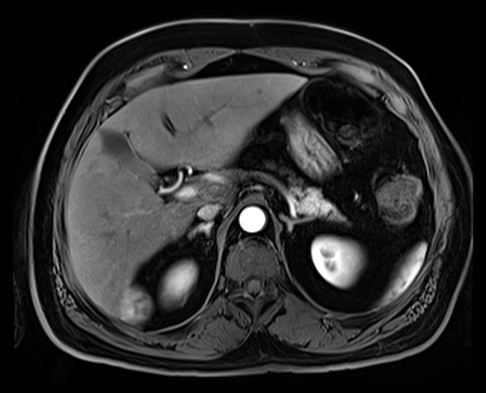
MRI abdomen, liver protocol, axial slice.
Arterial phase T1 with fat suppression.
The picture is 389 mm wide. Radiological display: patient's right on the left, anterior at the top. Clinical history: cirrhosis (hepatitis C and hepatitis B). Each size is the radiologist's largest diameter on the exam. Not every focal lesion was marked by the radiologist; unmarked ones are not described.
{"findings": "A 5.0 cm observation in segments VI and VII is seen. It enhances more than the liver in the arterial phase. It is cut away from its widest part here.",
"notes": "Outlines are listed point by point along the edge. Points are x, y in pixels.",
"position": "The outline of the observation runs through (128, 289) (141, 291) (147, 297) (148, 314) (145, 318) (142, 318) (138, 321) (129, 321) (121, 314) (123, 292).", "impression": "With all sequences, the radiologist's category is LR-5, definitely HCC. HCC by imaging criteria."}